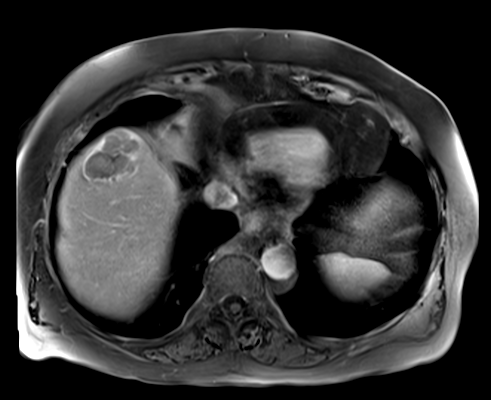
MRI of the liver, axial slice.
Fat-suppressed T1, delayed phase.
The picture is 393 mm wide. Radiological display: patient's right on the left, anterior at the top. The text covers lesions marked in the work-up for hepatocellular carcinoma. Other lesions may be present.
A 57 mm mass in segment 8 is seen. It shows washout in the delayed phase and has an enhancing capsule.